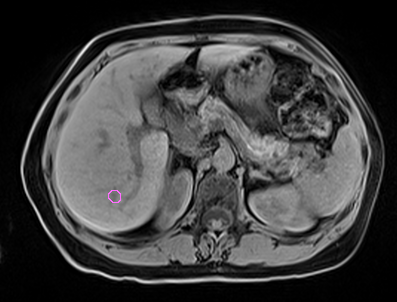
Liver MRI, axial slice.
Fat-suppressed T1 before contrast.
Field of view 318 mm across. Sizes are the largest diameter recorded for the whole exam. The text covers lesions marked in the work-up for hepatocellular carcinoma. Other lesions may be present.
A 14 mm segment 6 lesion is seen. It is darker than the liver on pre-contrast T1. This slice passes off its center.
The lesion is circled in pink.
With all sequences, the radiologist's category is LI-RADS LR-M. Biopsy: moderately differentiated hepatocellular carcinoma.